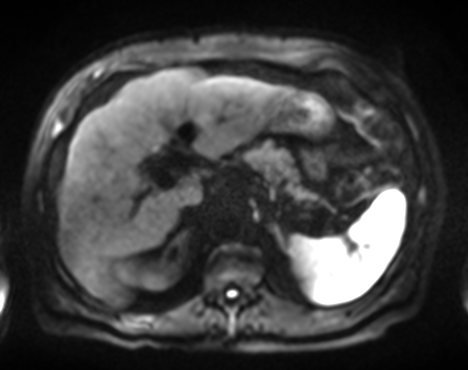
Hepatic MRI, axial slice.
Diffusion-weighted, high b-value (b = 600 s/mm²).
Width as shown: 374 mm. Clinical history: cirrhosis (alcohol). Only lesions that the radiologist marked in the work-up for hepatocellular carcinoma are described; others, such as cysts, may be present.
Findings: There is an observation of 16 mm in segment 3. It is slightly brighter than the liver on high b-value diffusion.
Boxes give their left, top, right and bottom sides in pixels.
Bounding box of the observation: left=196, top=113, right=210, bottom=127.
Impression: Reading of the full exam: LR-4, probably HCC. Biopsy showed moderately differentiated hepatocellular carcinoma.